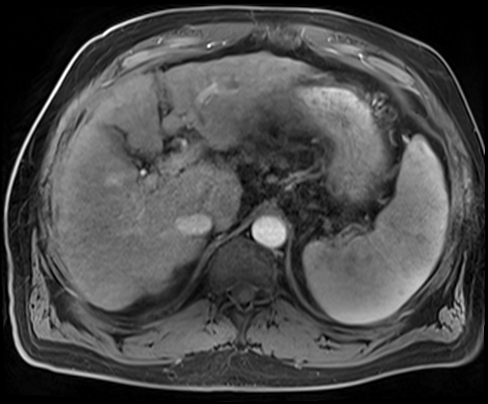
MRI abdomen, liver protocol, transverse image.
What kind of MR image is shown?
T1 fat-sat after contrast, arterial phase.
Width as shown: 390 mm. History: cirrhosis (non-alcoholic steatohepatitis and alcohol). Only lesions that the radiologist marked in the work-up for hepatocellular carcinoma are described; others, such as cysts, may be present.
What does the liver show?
There is a nodule of 18 mm in segment 5. It is hyperintense in the arterial phase. It is cut away from its widest part here.
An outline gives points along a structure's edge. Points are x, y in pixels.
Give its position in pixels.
The outline of the nodule runs through (116, 173) (120, 173) (122, 175) (122, 182) (115, 183) (110, 181) (110, 176).